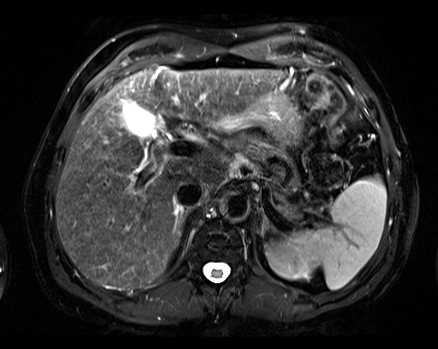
MRI abdomen, liver protocol, axial slice.
T2 with fat suppression.
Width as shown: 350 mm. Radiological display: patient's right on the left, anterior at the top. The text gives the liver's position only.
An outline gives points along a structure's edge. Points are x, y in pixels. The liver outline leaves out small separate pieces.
Liver outline: 151,68 166,69 181,73 204,70 278,72 282,77 265,94 257,96 248,103 231,109 225,114 216,116 182,114 161,115 135,104 125,104 122,106 121,119 123,125 135,141 142,158 149,168 159,167 178,159 193,156 207,148 216,159 218,170 215,177 207,183 200,179 193,179 180,183 174,187 173,200 183,213 175,244 157,274 150,280 139,284 115,286 112,284 105,284 98,279 93,278 72,258 64,242 59,219 61,180 66,165 70,159 70,151 75,138 93,109 121,82 137,72.